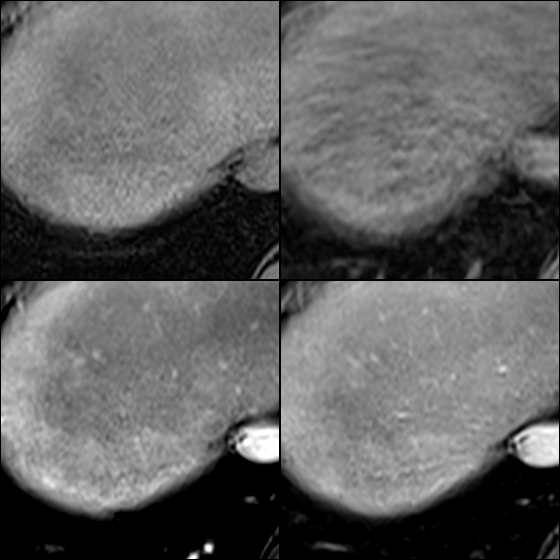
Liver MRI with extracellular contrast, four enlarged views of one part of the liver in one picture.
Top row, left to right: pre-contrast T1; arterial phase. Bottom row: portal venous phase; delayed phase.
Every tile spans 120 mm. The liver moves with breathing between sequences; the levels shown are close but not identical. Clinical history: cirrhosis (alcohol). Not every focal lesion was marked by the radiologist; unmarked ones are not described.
{"impression": "No hepatocellular carcinoma was diagnosed in this patient."}